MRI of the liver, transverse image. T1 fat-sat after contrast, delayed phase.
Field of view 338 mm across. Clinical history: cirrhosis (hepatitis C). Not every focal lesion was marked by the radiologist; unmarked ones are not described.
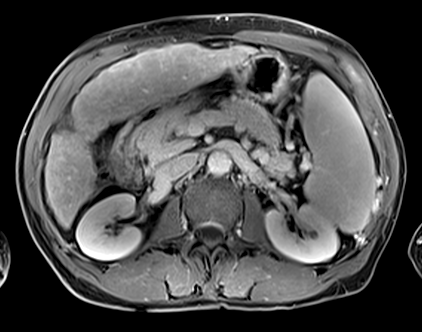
Description: Observation of 2.9 cm in segment V. It is about isointense to the liver in the delayed phase. It is cut away from its widest part here. The radiologist also recorded an enhancing capsule in the delayed phase. Washout in the delayed phase was recorded for this lesion and is subtle at most on this image.
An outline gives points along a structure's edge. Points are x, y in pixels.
The outline of the observation runs through 71,135 77,135 86,145 86,153 83,156 73,155 69,151 68,141.